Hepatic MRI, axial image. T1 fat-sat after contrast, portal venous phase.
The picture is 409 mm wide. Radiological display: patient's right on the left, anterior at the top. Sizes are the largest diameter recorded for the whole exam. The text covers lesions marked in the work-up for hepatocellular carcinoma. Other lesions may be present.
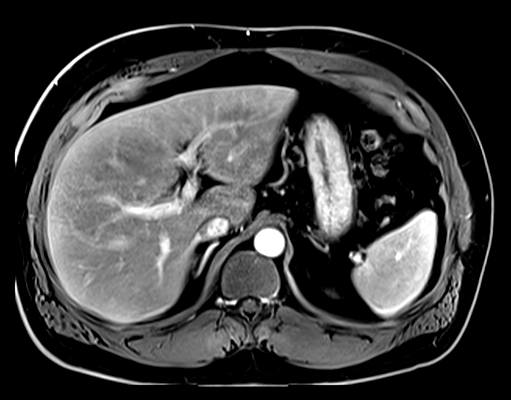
No HCC was found on this exam. Chronic liver disease without cirrhosis.